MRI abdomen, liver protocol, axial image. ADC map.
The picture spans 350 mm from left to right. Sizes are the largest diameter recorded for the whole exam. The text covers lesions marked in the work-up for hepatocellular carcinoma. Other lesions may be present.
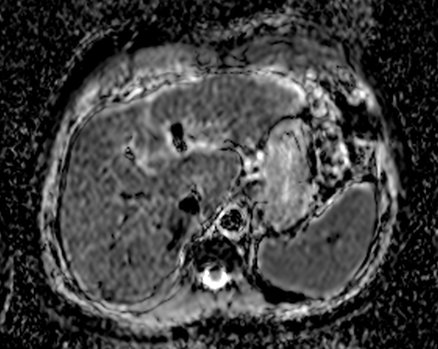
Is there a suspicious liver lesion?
32 mm segment 7 lesion. It is visible on the ADC map.